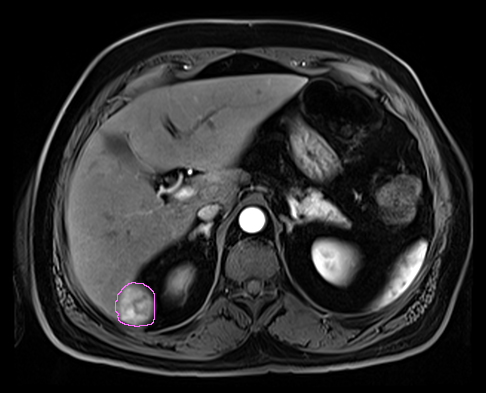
Hepatic MRI, axial slice.
T1 fat-sat after contrast, arterial phase.
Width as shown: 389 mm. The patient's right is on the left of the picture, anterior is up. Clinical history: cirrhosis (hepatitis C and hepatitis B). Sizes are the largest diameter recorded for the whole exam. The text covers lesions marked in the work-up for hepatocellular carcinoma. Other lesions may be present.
FINDINGS: There is a 50 mm lesion in segments 6 and 7. It enhances more than the liver in the arterial phase. This slice passes off its center.
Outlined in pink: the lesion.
Conclusion: With all sequences, the radiologist's category is LR-5 (definitely HCC). Diagnosed as hepatocellular carcinoma on imaging.